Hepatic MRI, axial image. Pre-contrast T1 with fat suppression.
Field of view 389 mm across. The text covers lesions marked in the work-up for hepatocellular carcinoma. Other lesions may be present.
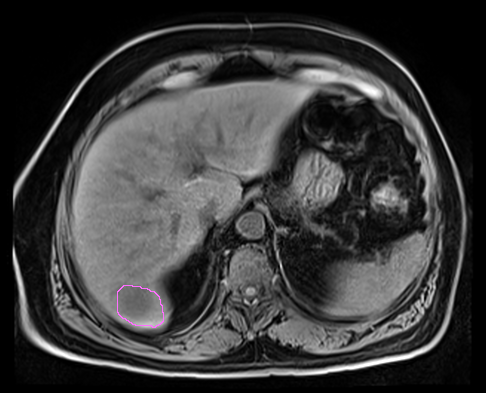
There is a lesion of 50 mm in segments 6 and 7. It is darker than the liver on pre-contrast T1. This slice passes off its center.
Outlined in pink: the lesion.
Reading of the full exam: LR-5 (definitely HCC). HCC by imaging criteria.